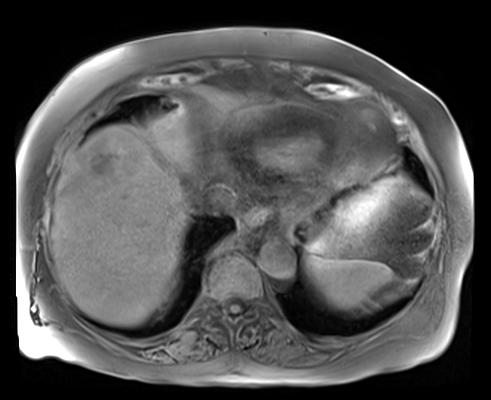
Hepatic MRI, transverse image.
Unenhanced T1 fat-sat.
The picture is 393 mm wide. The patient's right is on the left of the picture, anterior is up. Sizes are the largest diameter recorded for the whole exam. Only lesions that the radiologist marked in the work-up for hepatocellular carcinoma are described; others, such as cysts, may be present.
- Findings: A 57 mm segment 8 mass is seen. It has nearly the same signal as the liver on pre-contrast T1.
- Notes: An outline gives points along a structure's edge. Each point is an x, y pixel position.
- Position: Outline of the mass: 111,129 134,136 140,144 143,164 138,174 133,177 98,175 87,165 87,156 92,145 104,132.
- Impression: Reading of the full exam: LI-RADS LR-5. Diagnosed as hepatocellular carcinoma on imaging.